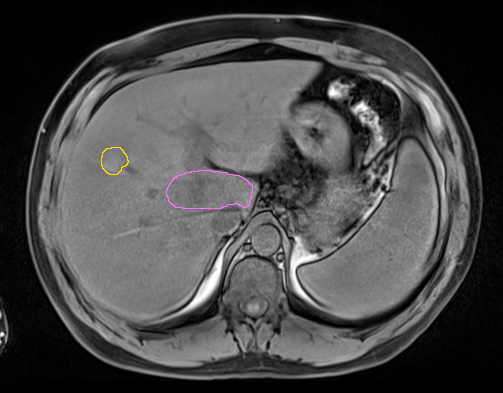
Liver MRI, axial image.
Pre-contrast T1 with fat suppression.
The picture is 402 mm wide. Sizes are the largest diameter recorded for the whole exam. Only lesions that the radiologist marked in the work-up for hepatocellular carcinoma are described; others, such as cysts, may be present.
This image shows a lesion of 22 mm in segment VIII. It is mildly hyperintense on pre-contrast T1. There is a 70 mm lesion in segment I. It is darker than the liver on pre-contrast T1.
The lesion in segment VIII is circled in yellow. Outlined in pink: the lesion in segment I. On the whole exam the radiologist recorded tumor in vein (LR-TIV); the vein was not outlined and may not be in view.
Whole exam. The lesion in segment VIII: LR-3, biopsy-proven dysplastic nodule. The lesion in segment I: recorded as HCC.